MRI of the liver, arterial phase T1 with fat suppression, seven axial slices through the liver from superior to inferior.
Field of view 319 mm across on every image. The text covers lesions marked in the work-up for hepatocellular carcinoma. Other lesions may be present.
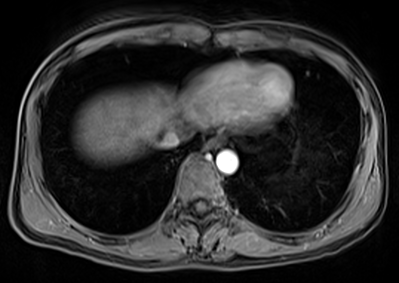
Image 1
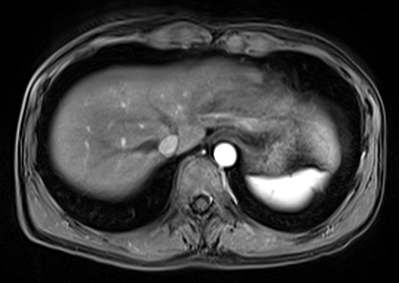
Image 2
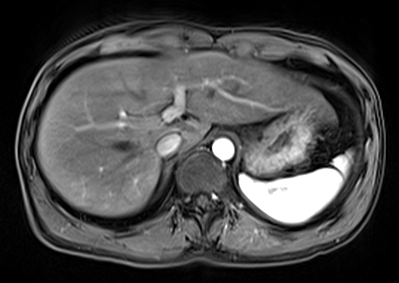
Image 3
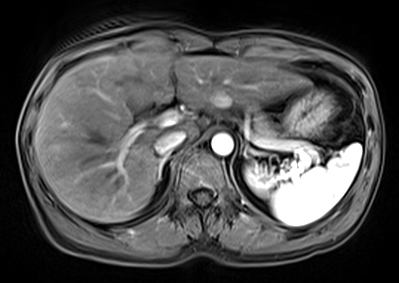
Image 4: An 18 mm segment III lesion enhances more than the liver in the arterial phase.
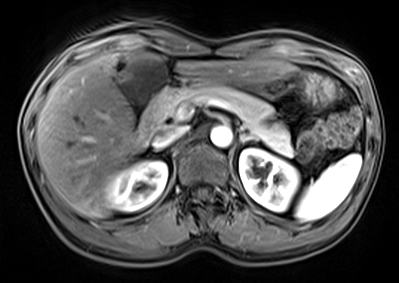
Image 5
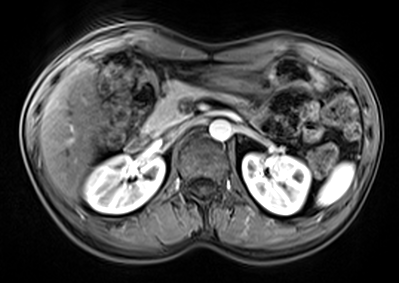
Image 6
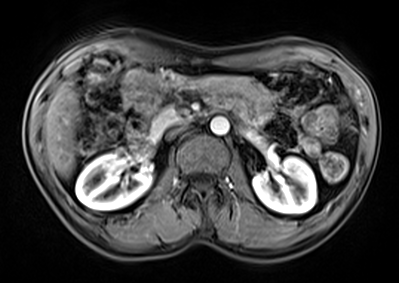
Image 7
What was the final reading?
One lesion marked on this exam: 18 mm lesion in segment III, LR-5, biopsy-proven HCC. Recorded pattern: single tumor; Barcelona criteria: very early stage. The liver is cirrhotic. The radiologist recorded mild cirrhotic distortion.